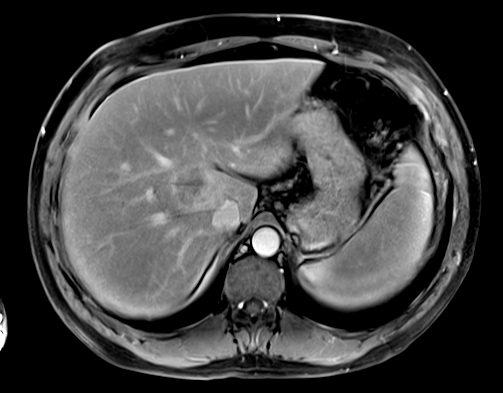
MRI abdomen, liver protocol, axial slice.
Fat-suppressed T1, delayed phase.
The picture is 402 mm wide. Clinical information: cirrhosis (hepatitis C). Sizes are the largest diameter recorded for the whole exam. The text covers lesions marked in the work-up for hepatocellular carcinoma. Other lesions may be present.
Findings: 70 mm observation in segment 1. It has nearly the same signal as the liver in the delayed phase. This slice passes off its center. The radiologist also recorded an enhancing capsule in the delayed phase. Washout in the delayed phase was recorded for this lesion and is subtle at most on this image.
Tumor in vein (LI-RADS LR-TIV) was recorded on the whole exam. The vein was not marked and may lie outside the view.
Summary: Recorded diagnosis: HCC.